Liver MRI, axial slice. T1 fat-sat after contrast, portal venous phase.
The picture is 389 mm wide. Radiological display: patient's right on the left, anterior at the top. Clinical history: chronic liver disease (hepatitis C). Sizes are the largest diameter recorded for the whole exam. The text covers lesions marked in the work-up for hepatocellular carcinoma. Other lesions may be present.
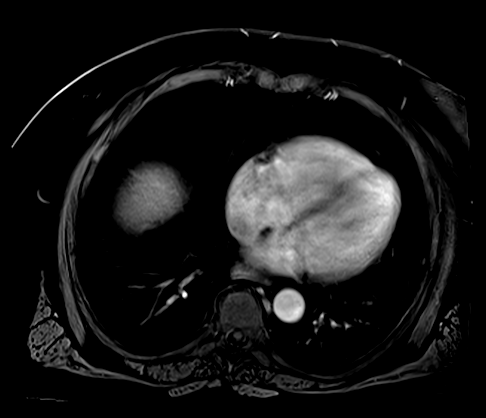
Summary: This patient had no HCC.
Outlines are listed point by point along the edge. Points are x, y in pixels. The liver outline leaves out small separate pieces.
The liver's border passes through (147, 164) (157, 164) (174, 172) (184, 184) (187, 191) (187, 197) (181, 206) (163, 223) (142, 235) (137, 235) (129, 232) (118, 221) (115, 215) (115, 199) (121, 186) (140, 168).